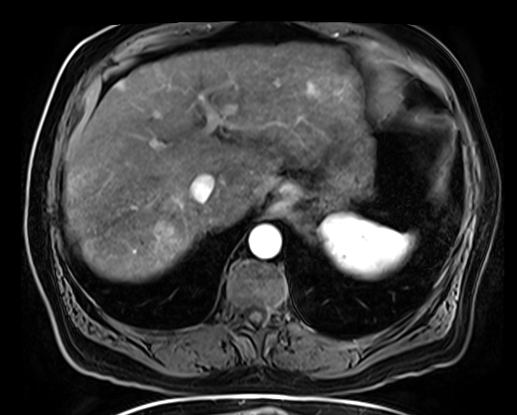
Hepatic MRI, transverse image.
Arterial phase T1 with fat suppression.
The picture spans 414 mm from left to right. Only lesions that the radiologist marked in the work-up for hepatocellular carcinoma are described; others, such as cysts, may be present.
Findings: 28 mm segment VII observation. It enhances more than the liver in the arterial phase. This slice passes off its center.
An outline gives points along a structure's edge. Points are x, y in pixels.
The outline of the observation runs through (157, 225) (169, 225) (171, 234) (166, 240) (160, 241) (155, 237) (155, 228).